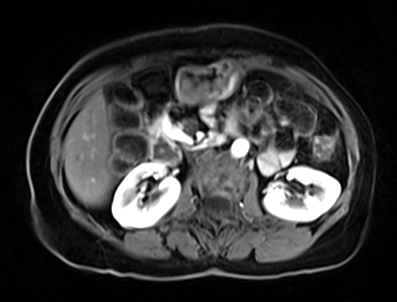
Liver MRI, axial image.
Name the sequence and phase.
Fat-suppressed T1, arterial phase.
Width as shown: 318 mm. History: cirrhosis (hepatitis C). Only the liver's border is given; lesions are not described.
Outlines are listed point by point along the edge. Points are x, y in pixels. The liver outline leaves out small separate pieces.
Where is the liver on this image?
The liver's border passes through (98, 94) (102, 96) (108, 110) (111, 128) (109, 153) (107, 157) (107, 166) (111, 175) (111, 183) (103, 200) (100, 202) (90, 202) (78, 193) (67, 174) (66, 143) (72, 127) (82, 112).